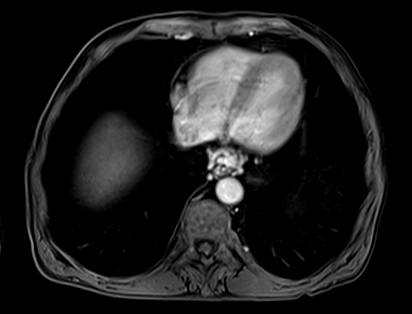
MRI abdomen, liver protocol, axial image.
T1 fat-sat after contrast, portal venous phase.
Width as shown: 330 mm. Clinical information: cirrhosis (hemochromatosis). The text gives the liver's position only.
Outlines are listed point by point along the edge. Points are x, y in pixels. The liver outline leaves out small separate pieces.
The liver's border passes through (107, 114) (127, 115) (141, 121) (141, 130) (150, 150) (152, 168) (147, 177) (116, 206) (102, 211) (93, 211) (77, 205) (71, 196) (72, 162) (84, 138) (92, 127) (100, 118).